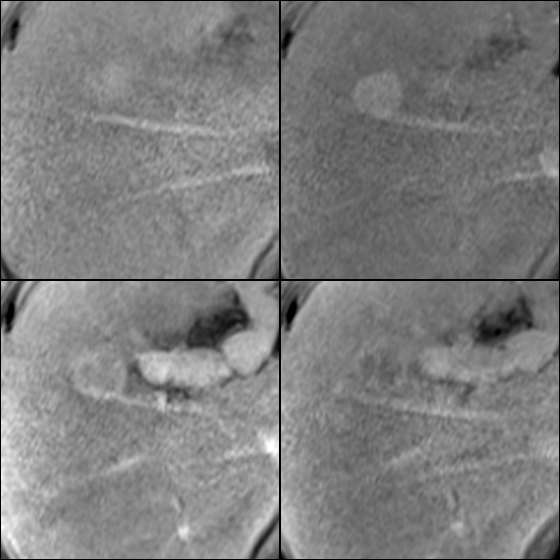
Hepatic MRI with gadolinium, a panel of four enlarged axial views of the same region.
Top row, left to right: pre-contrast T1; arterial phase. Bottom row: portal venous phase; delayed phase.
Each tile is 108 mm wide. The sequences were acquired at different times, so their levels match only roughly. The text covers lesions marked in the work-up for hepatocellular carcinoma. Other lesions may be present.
Description: A lesion in segment VIII is seen. It is about isointense to the liver on pre-contrast T1. It enhances more than the liver in the arterial phase. It is about isointense to the liver in the portal venous phase. It shows washout in the delayed phase. The radiologist also recorded an enhancing capsule.
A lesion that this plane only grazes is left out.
Impression: Segment VIII lesion. LI-RADS category LR-5 (definitely HCC). Diagnosed as hepatocellular carcinoma on imaging.